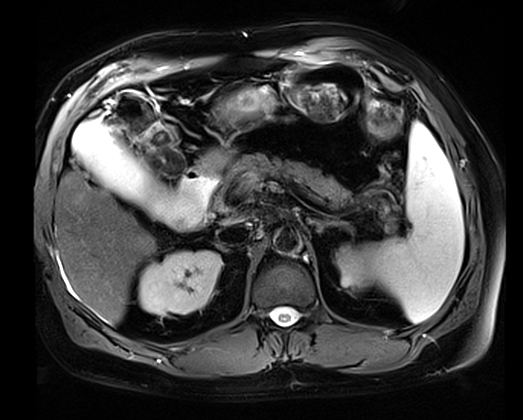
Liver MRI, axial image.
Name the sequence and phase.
Fat-suppressed T2.
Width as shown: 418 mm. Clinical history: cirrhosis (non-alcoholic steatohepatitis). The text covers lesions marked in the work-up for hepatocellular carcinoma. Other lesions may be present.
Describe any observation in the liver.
This image shows a 1.8 cm segment 5 lesion. It is slightly brighter than the liver on T2.
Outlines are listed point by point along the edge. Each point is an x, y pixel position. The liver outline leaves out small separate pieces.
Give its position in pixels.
Outline of the lesion: (76, 191) (86, 192) (89, 195) (89, 208) (86, 211) (76, 207).
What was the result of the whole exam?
Reading of the full exam: LI-RADS category LR-4 (probably HCC). Recorded as a presumed dysplastic nodule; not diagnosed as HCC.
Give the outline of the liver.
Liver outline: (73, 172) (76, 172) (87, 186) (95, 191) (100, 191) (108, 195) (124, 212) (131, 215) (133, 220) (150, 234) (155, 243) (155, 247) (148, 251) (139, 260) (130, 276) (124, 293) (123, 311) (118, 324) (113, 324) (100, 310) (83, 300) (72, 281) (63, 252) (58, 243) (57, 230) (55, 227) (55, 212) (57, 210) (58, 193) (64, 176).